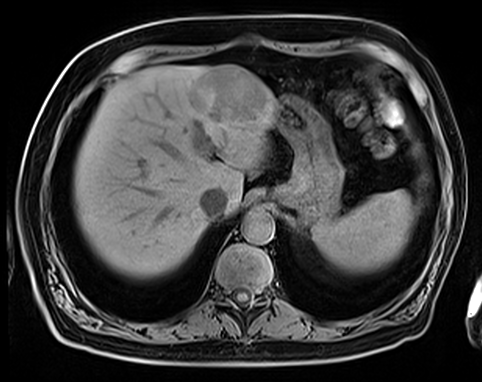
MRI of the liver, axial slice.
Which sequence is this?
Pre-contrast T1 with fat suppression.
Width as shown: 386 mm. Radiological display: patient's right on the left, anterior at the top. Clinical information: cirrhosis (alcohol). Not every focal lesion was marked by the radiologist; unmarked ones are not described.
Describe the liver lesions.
This image shows a lesion of 62 mm in segments II and III. It has low signal on pre-contrast T1.
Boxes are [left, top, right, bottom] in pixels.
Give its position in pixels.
Bounding box of the lesion: [196, 64, 267, 120].
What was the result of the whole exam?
Reading of the full exam: LI-RADS category LR-5 (definitely HCC). HCC by imaging criteria.